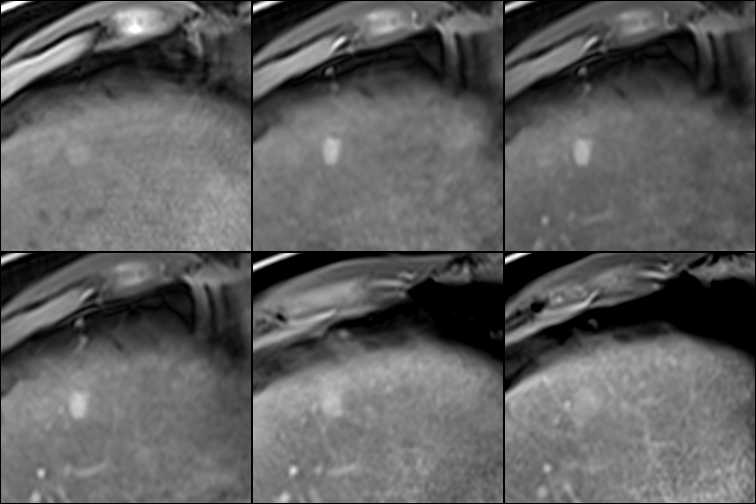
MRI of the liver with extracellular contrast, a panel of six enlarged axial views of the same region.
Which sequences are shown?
Top row, left to right: pre-contrast T1; arterial phase, first of three in one breath-hold; arterial phase, second of three in one breath-hold. Bottom row: third of three arterial acquisitions; portal venous phase; delayed phase.
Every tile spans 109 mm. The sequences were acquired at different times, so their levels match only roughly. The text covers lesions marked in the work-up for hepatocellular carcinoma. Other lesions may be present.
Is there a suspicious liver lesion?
This image shows a segment 2 lesion. It can be seen on pre-contrast T1. It is hyperenhancing in the arterial phase. It remains hyperintense to the liver in the portal venous phase without washout and shows no capsule. It remains hyperintense to the liver in the delayed phase without washout. These views pass off its widest part.
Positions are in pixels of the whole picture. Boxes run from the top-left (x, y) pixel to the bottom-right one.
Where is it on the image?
Position of the lesion on the third arterial phase tile: (72, 390) to (85, 420).
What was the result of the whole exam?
Segment 2 lesion. LI-RADS LR-4. The major features alone give LR-3; ancillary features allow a step up to LR-4. The radiologist's working diagnosis was a dysplastic nodule.